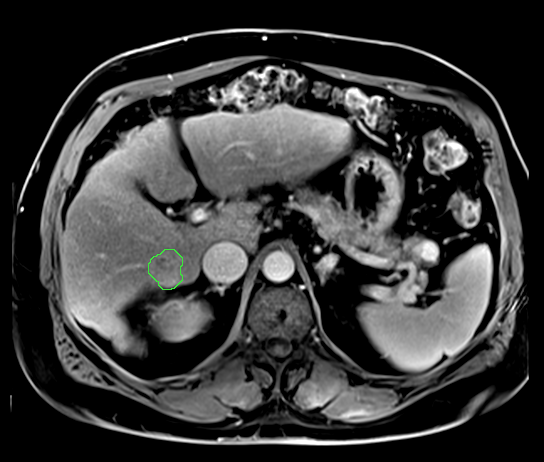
MRI of the liver, transverse image.
Fat-suppressed T1, delayed phase.
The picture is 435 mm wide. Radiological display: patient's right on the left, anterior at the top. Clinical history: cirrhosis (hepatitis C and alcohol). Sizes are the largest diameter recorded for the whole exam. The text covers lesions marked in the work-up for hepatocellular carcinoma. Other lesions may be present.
- Findings: Mass of 32 mm in segment 6. It has nearly the same signal as the liver in the delayed phase and is bordered by an enhancing capsule. The radiologist also recorded washout in the delayed phase, which is at most subtle on this image.
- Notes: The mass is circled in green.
- Impression: On the whole exam it was read as LI-RADS LR-5. HCC by imaging criteria.